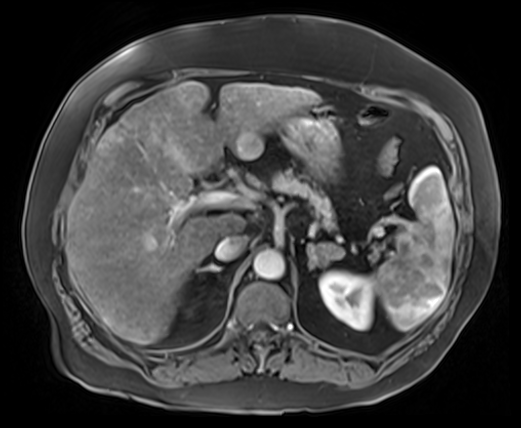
MRI abdomen, liver protocol, transverse image.
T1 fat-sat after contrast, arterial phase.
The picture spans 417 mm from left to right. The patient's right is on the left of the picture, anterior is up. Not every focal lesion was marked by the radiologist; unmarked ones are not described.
Findings: 17 mm segment VI nodule. It enhances more than the liver in the arterial phase. A 25 mm segment III nodule is seen. It is brighter than the liver in the arterial phase.
IMPRESSION: Whole exam. The nodule in segment VI: LR-5, HCC by imaging. The nodule in segment III: LR-5, HCC by imaging.